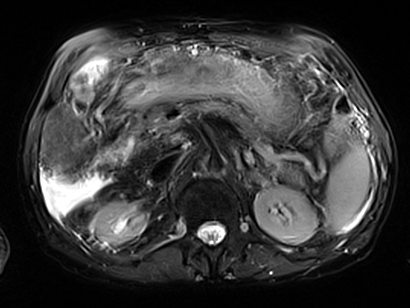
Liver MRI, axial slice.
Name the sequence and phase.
T2 with fat suppression.
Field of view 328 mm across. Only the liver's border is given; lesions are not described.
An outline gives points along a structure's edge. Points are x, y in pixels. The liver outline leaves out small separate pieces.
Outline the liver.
Liver outline: 57,107 65,107 70,110 86,139 85,148 74,156 71,161 65,164 58,164 43,157 43,130 45,128 46,121. A separate part of the liver in this plane: 185,55 193,61 190,63 170,66 166,69 156,69 156,64 164,58 182,58.